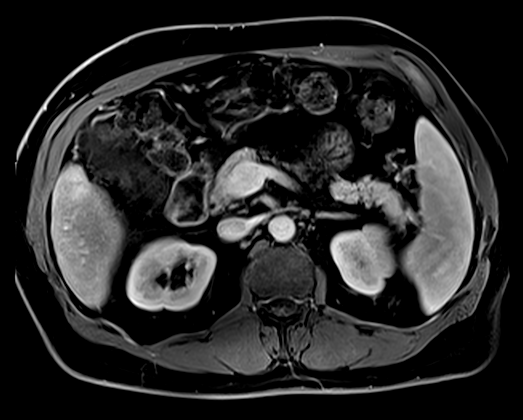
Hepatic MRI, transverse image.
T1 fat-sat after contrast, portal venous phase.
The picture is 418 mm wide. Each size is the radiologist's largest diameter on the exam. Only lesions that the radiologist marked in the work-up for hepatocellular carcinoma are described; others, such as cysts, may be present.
FINDINGS: 18 mm nodule in segment V. It remains hyperintense to the liver in the portal venous phase without washout and shows no capsule.
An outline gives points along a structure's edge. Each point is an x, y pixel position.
The outline of the nodule runs through (73, 184) (79, 184) (87, 189) (87, 198) (74, 201) (69, 194).